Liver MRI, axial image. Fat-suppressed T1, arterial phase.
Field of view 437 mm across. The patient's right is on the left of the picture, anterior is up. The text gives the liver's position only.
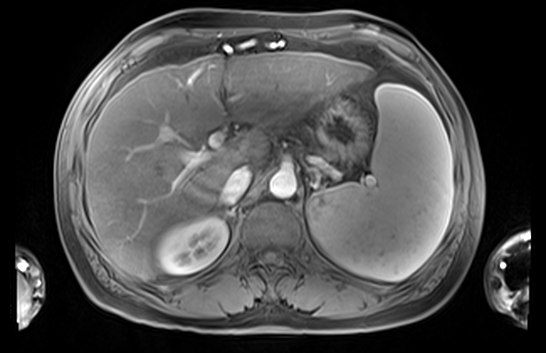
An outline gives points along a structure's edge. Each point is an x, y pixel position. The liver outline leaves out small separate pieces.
The liver's border passes through 203,54 315,54 317,56 343,57 352,59 358,64 372,66 377,69 377,73 370,80 363,83 358,83 343,90 334,90 328,95 316,98 300,111 291,125 280,136 276,147 266,158 259,175 256,177 256,184 251,192 251,197 241,213 235,216 182,216 175,219 164,230 152,251 150,269 155,277 155,285 140,283 138,280 126,278 114,262 109,259 92,231 87,212 86,184 89,132 99,113 99,108 124,81 133,81 140,72 146,71 160,62.